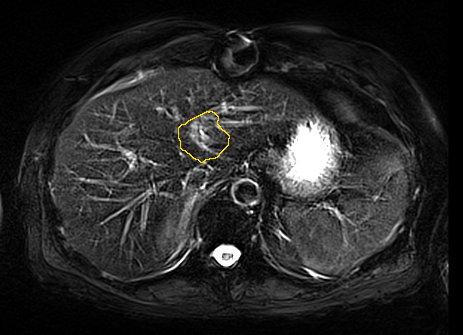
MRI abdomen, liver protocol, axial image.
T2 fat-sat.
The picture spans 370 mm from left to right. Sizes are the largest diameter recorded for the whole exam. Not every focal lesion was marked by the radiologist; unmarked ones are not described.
Reading: Nodule in segments 2 and 4. It is slightly brighter than the liver on T2.
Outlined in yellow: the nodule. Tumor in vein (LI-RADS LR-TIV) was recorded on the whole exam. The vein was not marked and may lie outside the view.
Summary: Tissue diagnosis: well differentiated HCC.